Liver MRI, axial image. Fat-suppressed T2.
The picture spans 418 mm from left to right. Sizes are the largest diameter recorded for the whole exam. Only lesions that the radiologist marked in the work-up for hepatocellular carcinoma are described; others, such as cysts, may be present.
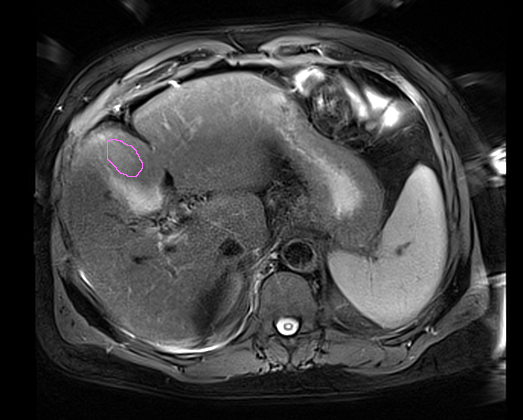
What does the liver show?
A lesion of 3.2 cm in segment 4 is seen. It is slightly brighter than the liver on T2.
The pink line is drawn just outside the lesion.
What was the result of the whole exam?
With all sequences, the radiologist's category is LR-5, definitely HCC. Diagnosed as hepatocellular carcinoma on imaging.